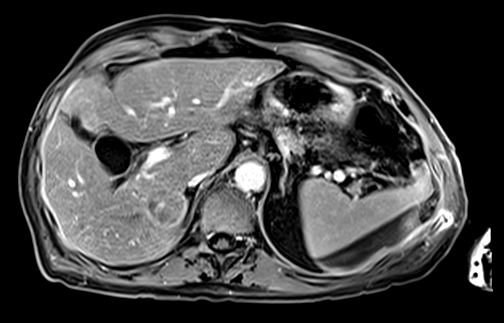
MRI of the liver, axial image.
Fat-suppressed T1, delayed phase.
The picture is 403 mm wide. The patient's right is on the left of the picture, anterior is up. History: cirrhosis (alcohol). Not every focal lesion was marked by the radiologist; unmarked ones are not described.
Description: A 35 mm segment 7 lesion is seen. It is darker than the liver in the delayed phase (washout) and has an enhancing capsule.
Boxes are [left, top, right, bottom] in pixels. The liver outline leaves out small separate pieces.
Position of the lesion: [145, 191, 184, 225].
Conclusion: On the whole exam it was read as LI-RADS category LR-5 (definitely HCC). Biopsy: well differentiated hepatocellular carcinoma.
The liver lies within [41, 60, 286, 264].